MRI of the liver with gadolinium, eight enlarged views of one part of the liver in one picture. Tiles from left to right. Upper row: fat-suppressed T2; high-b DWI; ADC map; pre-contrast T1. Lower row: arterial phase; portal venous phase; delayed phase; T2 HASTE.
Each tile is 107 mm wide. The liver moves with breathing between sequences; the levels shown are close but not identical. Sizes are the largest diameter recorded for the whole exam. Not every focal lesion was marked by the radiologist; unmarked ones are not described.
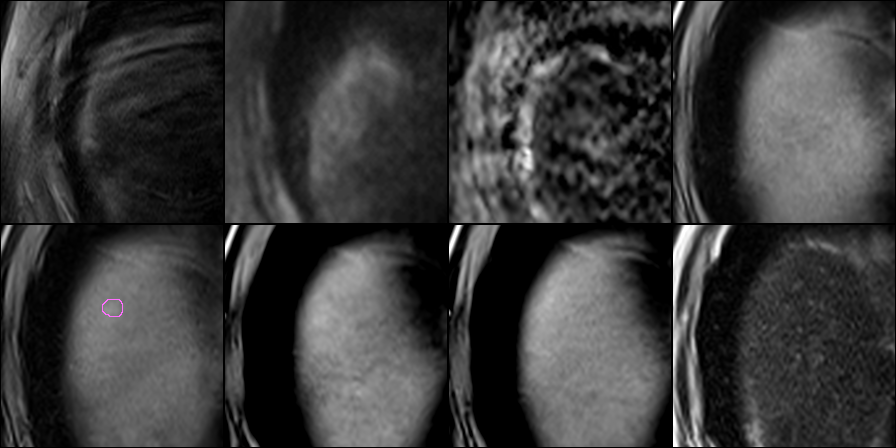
There is a 9 mm segment 8 lesion. It shows arterial phase hyperenhancement. It is not visible on pre-contrast T1.
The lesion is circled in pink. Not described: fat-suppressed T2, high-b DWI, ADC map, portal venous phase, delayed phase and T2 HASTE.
LI-RADS category LR-4 (probably HCC). Recorded as a presumed dysplastic nodule; not diagnosed as HCC.